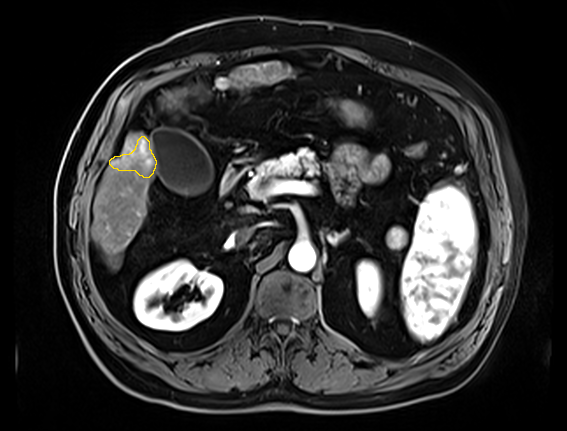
Liver MRI, axial image.
Fat-suppressed T1, arterial phase.
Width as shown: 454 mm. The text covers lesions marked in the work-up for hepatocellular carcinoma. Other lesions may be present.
48 mm lesion in segment V. It is hyperenhancing in the arterial phase. It is cut away from its widest part here.
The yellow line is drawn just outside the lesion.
On the whole exam it was read as LR-5, definitely HCC. Biopsy showed well differentiated hepatocellular carcinoma.